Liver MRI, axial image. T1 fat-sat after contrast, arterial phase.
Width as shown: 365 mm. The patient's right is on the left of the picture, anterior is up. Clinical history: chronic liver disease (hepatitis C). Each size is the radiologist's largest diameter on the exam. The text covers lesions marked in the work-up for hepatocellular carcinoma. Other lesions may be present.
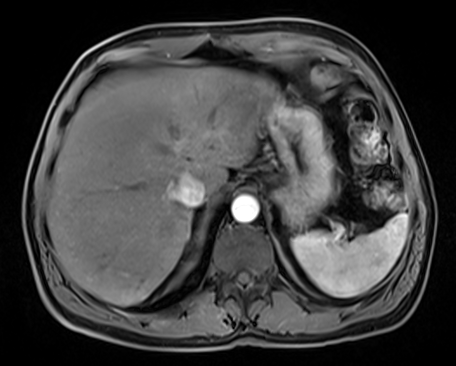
No HCC was found on this exam.
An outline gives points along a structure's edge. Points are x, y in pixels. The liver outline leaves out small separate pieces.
Liver outline: 139,67 195,69 226,68 242,72 251,77 269,81 272,85 273,91 264,107 263,122 256,131 256,146 251,157 235,166 216,164 215,165 217,167 225,170 226,175 224,179 209,192 205,191 201,180 187,168 184,169 181,177 168,183 165,191 168,197 174,204 190,210 182,251 163,280 147,294 136,300 118,302 90,292 72,277 64,267 49,232 49,204 53,179 64,153 71,125 75,119 85,93 90,87 96,85 100,77 103,75 123,68.